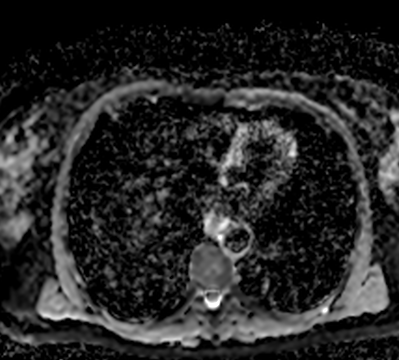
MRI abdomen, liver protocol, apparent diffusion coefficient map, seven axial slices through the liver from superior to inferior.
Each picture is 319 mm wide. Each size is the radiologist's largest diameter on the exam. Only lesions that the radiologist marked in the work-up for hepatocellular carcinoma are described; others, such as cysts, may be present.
(1/7)
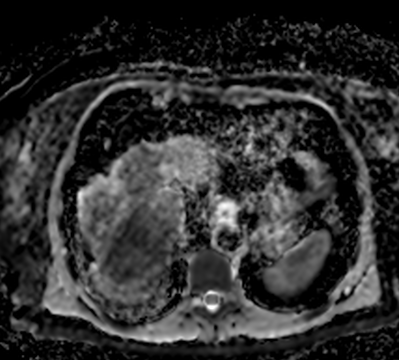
(2/7)
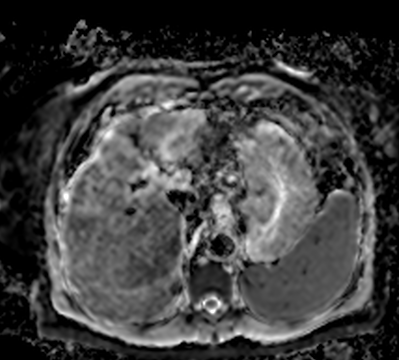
(3/7)
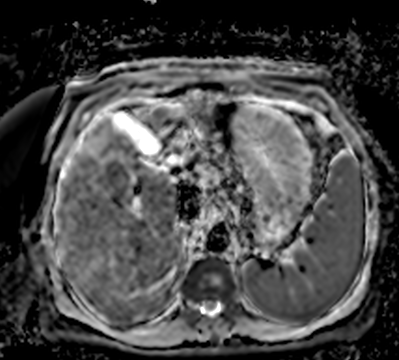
(4/7)
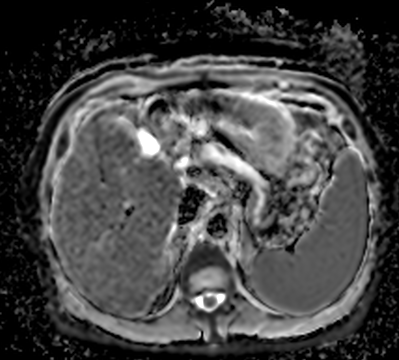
(5/7)
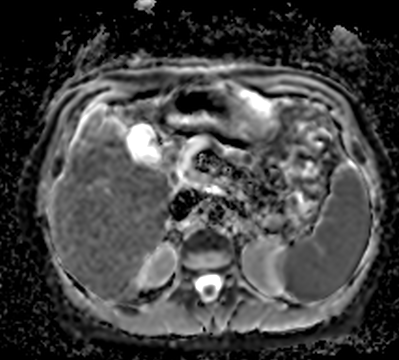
(6/7)
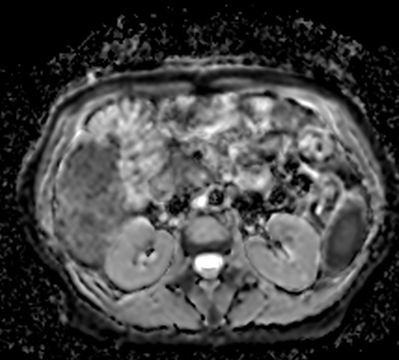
(7/7)
Impression: This patient had no HCC. The liver is cirrhotic.